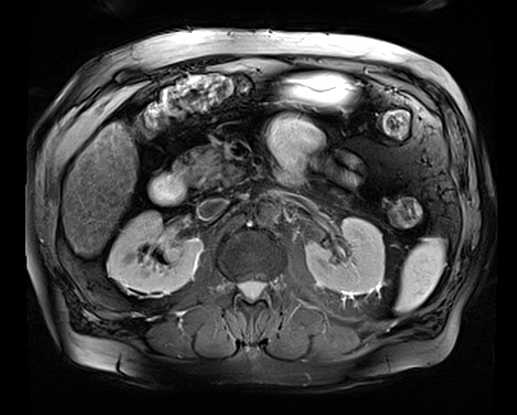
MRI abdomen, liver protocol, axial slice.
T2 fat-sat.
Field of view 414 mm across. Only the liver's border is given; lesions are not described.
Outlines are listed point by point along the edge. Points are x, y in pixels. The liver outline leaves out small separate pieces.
The liver's border passes through 117,122 121,123 126,129 126,134 129,137 129,143 134,154 135,168 134,178 132,181 132,193 126,202 122,215 117,220 108,240 93,255 86,255 74,243 69,236 68,229 66,227 66,197 68,195 68,184 83,156 91,146 94,145 101,133 113,123.